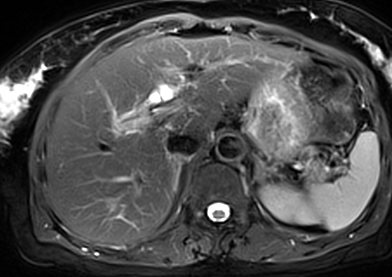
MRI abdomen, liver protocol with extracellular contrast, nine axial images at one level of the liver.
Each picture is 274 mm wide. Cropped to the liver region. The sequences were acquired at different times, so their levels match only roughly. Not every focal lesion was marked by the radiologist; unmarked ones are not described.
(1/9) T2 fat-sat. A lesion of 14 mm in segment 6 is hyperintense on T2.
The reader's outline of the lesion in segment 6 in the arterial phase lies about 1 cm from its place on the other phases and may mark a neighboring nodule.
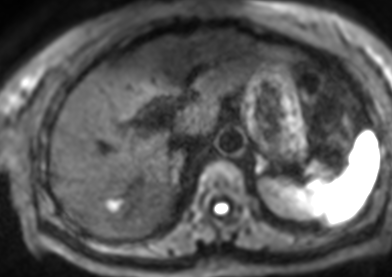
(2/9) DWI at high b-value (b = 800 s/mm²). The lesion is hyperintense on high b-value diffusion.
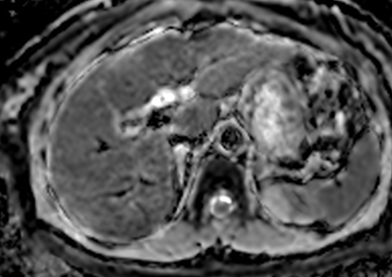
(3/9) Apparent diffusion coefficient map. The lesion can be seen on the ADC map.
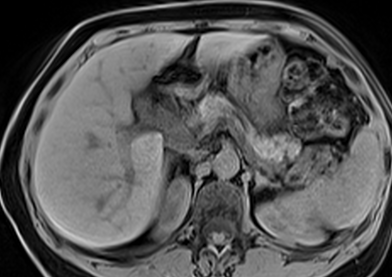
(4/9) Unenhanced T1 fat-sat. The lesion is darker than the liver on pre-contrast T1.
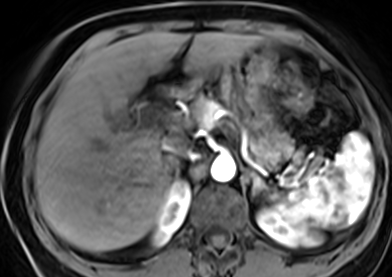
(5/9) First of three arterial acquisitions.
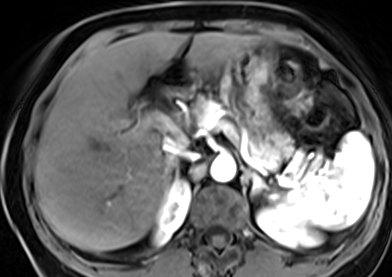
(6/9) Arterial phase, second of three in one breath-hold.
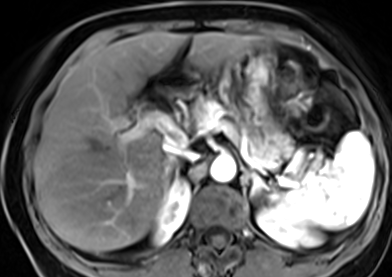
(7/9) Arterial phase, third of three in one breath-hold. The lesion has nearly the same signal as the liver in the arterial phase.
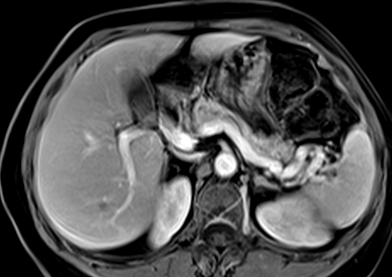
(8/9) Portal venous phase T1 with fat suppression. The lesion washes out in the portal venous phase.
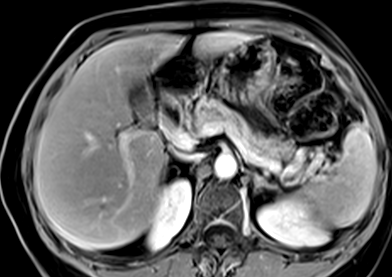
(9/9) T1 fat-sat after contrast, delayed phase. The lesion washes out in the delayed phase.
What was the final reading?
Lesion of 14 mm in segment 6. LI-RADS LR-M. Tissue diagnosis: moderately differentiated HCC.